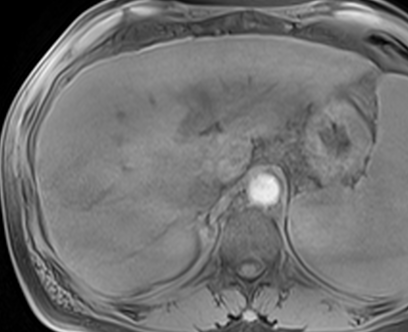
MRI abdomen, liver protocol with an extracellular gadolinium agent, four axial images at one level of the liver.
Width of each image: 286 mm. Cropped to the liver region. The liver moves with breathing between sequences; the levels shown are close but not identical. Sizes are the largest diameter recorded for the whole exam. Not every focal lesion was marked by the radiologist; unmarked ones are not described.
Image 1 of 4: Pre-contrast T1 with fat suppression. The nodule of 13 mm in segment 7 is not visible on pre-contrast T1.
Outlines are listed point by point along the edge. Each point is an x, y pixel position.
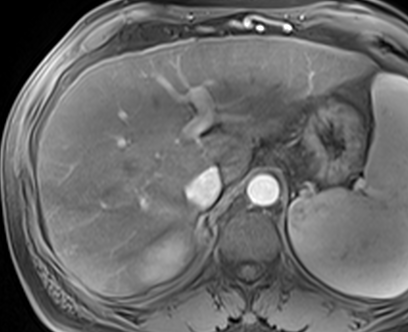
Image 2 of 4: Fat-suppressed T1, arterial phase. The nodule is brighter than the liver in the arterial phase. Outline of the nodule: 64,243 72,243 74,245 74,253 72,255 66,255 62,251.
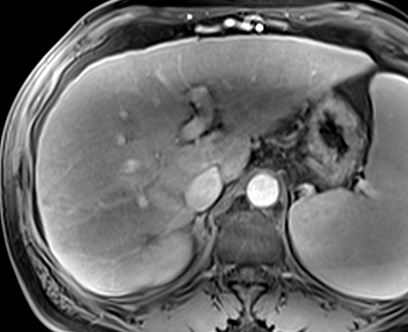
Image 3 of 4: Fat-suppressed T1, portal venous phase. The nodule is about isointense to the liver in the portal venous phase and is bordered by an enhancing capsule. The outline of the nodule runs through 63,241 69,243 69,249 67,251 61,249 61,243.
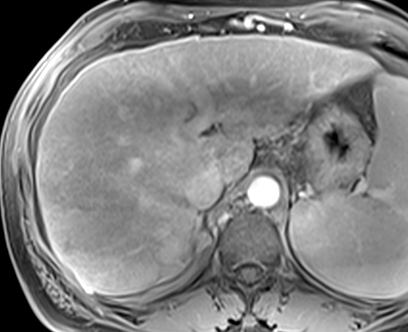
Image 4 of 4: Fat-suppressed T1, delayed phase. The nodule shows washout in the delayed phase and is bordered by an enhancing capsule. The outline of the nodule runs through 65,241 68,241 73,247 70,254 65,254 62,251 62,244.
- Impression: 13 mm nodule in segment 7. Major LI-RADS features recorded: arterial phase hyperenhancement, washout and an enhancing capsule. LR-5 (definitely HCC). Diagnosed as hepatocellular carcinoma on imaging.